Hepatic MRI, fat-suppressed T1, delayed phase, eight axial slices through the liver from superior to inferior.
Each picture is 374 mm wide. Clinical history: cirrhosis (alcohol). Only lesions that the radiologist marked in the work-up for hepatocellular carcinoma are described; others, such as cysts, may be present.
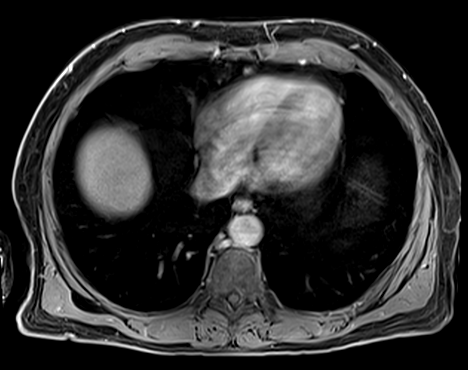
1.
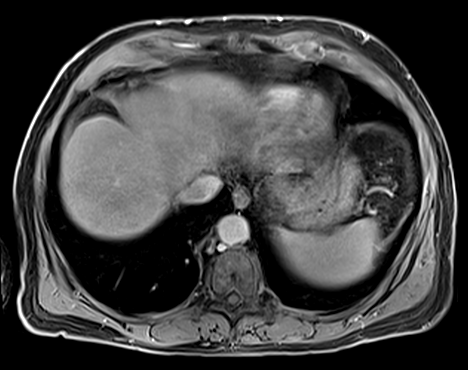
2.
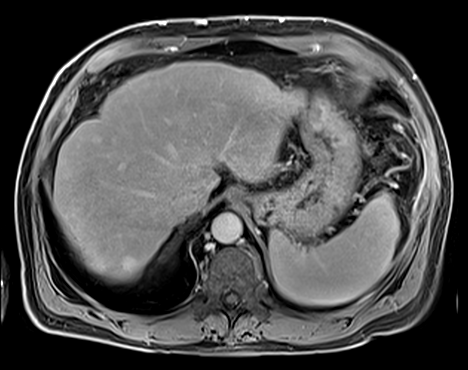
3. A lesion of 12 mm in segment VIII shows no washout in the delayed phase and has no enhancing capsule. A 15 mm lesion in segment VII remains hyperintense to the liver in the delayed phase without washout and has no enhancing capsule.
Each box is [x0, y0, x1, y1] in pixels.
Bounding box of the lesion in segment VIII: [93, 135, 101, 142]. Position of the lesion in segment VII: [123, 255, 135, 270].
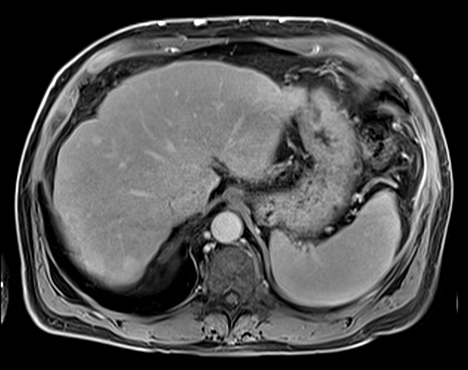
4. The lesion in segment VIII is seen again. Bounding box of the lesion in segment VIII: [92, 135, 101, 144]. The lesion in segment VII is seen again. The lesion in segment VII lies within [123, 258, 133, 266].
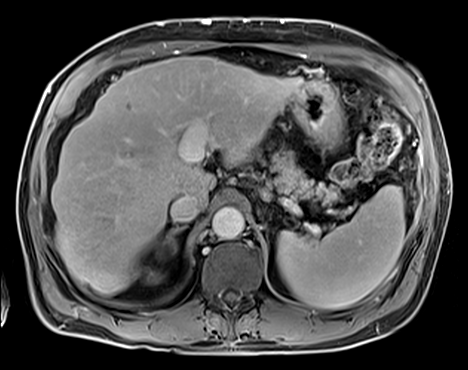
5.
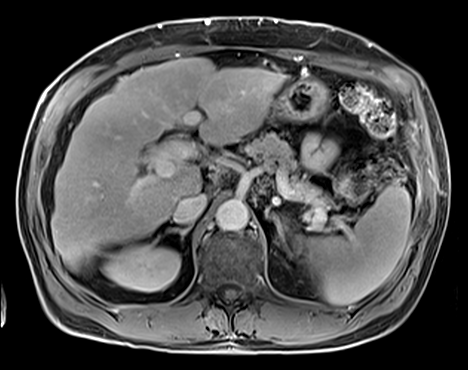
6. A 16 mm segment III lesion shows no washout in the delayed phase and has no enhancing capsule. Bounding box of the lesion in segment III: [206, 102, 223, 117].
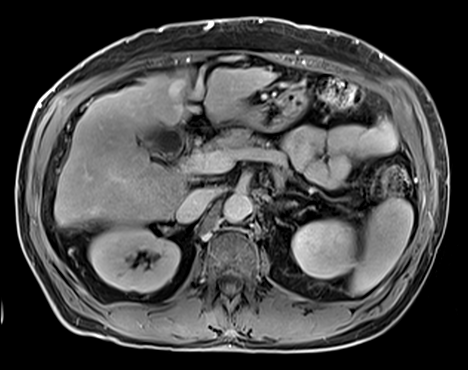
7. A 10 mm lesion in segment VI stays brighter than the liver in the delayed phase (no washout) and has no enhancing capsule. The lesion in segment VI lies within [92, 207, 100, 214].
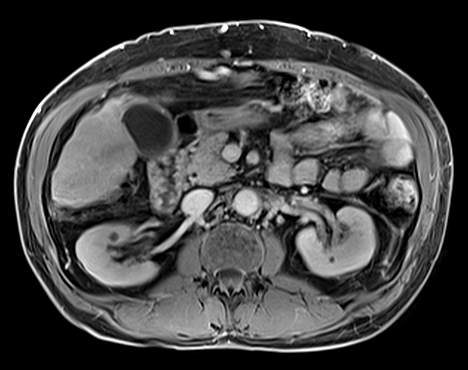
8.
Conclusion: Marked on the whole exam (four): 16 mm lesion in segment III, LR-4, biopsy-proven HCC; lesion of 15 mm in segment VII, LR-2, hemangioma; 12 mm lesion in segment VIII, LR-2, hemangioma; 10 mm segment VI lesion, LR-2, hemangioma. Single tumor, very early stage by the Barcelona criteria. The radiologist recorded moderate cirrhotic distortion.